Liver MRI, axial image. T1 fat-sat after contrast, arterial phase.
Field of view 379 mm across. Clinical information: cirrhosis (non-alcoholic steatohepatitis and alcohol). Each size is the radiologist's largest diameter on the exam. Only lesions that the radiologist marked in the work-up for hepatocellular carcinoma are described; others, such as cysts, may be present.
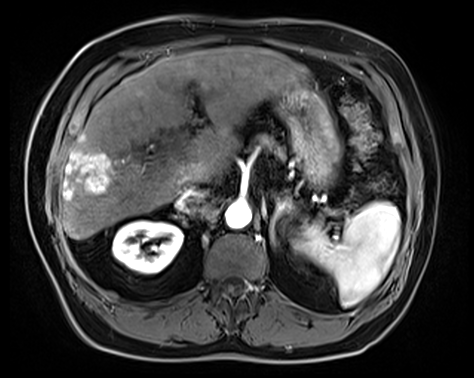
FINDINGS: A lesion of 6.3 cm in segments 5, 6, 7 and 8 is seen. It shows arterial phase hyperenhancement.
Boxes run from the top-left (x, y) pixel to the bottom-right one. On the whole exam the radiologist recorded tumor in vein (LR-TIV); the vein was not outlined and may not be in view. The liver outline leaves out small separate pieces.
The lesion lies within (62, 133) to (113, 201).
Summary: Tissue diagnosis: HCC.
Bounding box of the liver: (65, 53) to (305, 236).